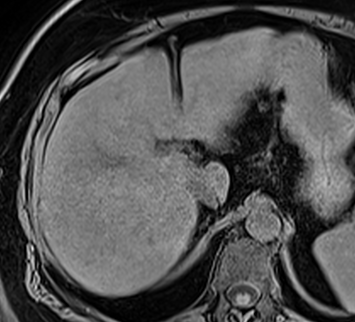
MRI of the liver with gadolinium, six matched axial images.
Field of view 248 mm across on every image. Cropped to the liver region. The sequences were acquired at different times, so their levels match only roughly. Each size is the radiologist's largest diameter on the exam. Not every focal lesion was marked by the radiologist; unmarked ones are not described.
1. Unenhanced T1 fat-sat.
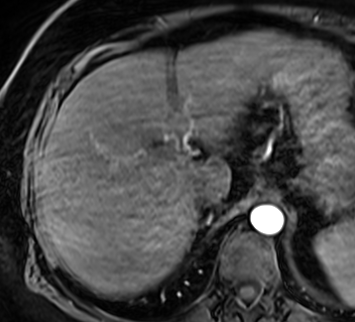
2. First of three arterial acquisitions.
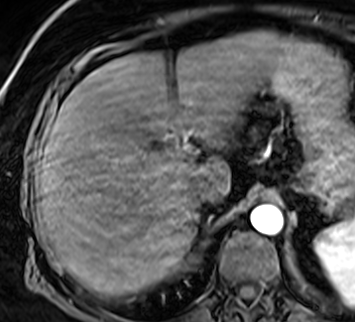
3. Arterial phase, second of three in one breath-hold.
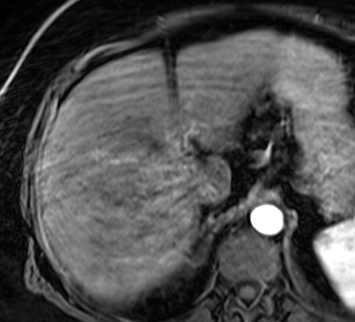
4. Arterial phase, third of three in one breath-hold.
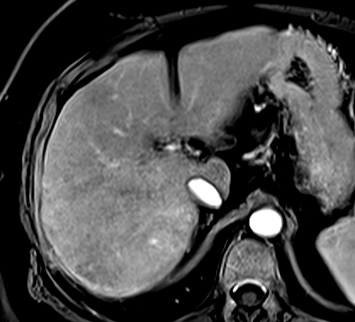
5. Portal venous phase T1 with fat suppression.
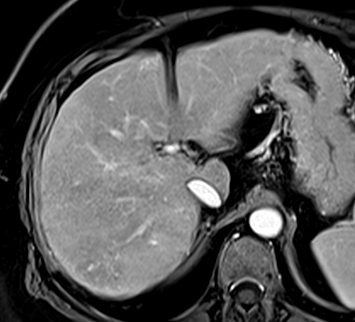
6. Delayed phase T1 with fat suppression.
{"impression": "No hepatocellular carcinoma was diagnosed in this patient. Background: cirrhosis."}